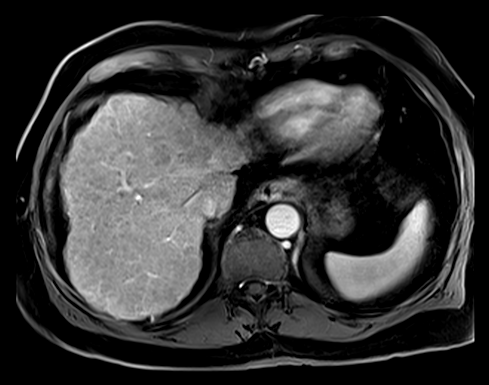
Hepatic MRI, transverse image.
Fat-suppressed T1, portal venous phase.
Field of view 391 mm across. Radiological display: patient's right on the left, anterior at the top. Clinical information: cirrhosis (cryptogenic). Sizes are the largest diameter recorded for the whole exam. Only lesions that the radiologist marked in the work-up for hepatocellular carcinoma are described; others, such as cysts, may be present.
Reading: There is a 31 mm lesion in segment 4. It shows washout in the portal venous phase. An enhancing capsule in the portal venous phase was recorded for this lesion.
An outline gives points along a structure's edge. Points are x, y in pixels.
The outline of the lesion runs through 157,142 165,142 171,153 171,163 168,169 157,168 148,159 148,151.
IMPRESSION: On the whole exam it was read as LR-5, definitely HCC. Diagnosed as hepatocellular carcinoma on imaging.